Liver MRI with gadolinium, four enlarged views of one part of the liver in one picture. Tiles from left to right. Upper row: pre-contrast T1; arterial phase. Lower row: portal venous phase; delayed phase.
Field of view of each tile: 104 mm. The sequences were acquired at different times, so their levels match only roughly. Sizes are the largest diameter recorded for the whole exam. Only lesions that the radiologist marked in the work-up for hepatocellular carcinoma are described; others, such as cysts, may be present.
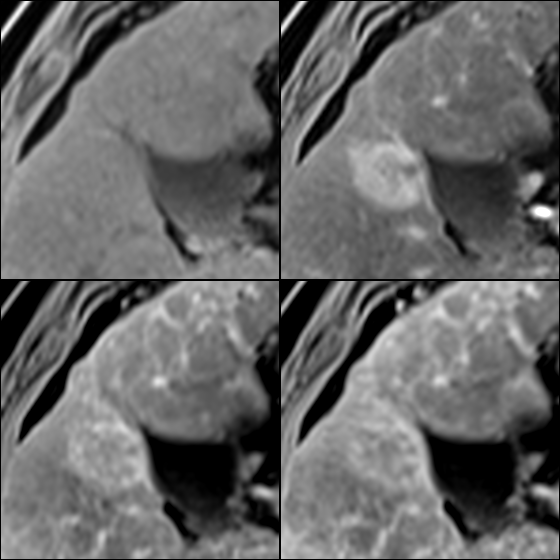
FINDINGS: There is a 48 mm observation in segment 5. It shows arterial phase hyperenhancement. It is brighter than the liver in the portal venous phase and is bordered by an enhancing capsule. It is about isointense to the liver in the delayed phase. It is not visible on pre-contrast T1. The radiologist also recorded washout, which is at most subtle on these views. It is cut away from its widest part on these views.
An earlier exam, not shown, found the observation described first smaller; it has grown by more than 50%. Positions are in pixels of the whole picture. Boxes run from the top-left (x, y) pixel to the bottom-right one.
On the arterial phase tile, the observation lies within (348, 137) to (423, 212).
IMPRESSION: 48 mm observation in segment 5. Major features: arterial phase hyperenhancement, washout, an enhancing capsule and threshold growth. LR-5 (definitely HCC). Tissue diagnosis: well differentiated HCC.